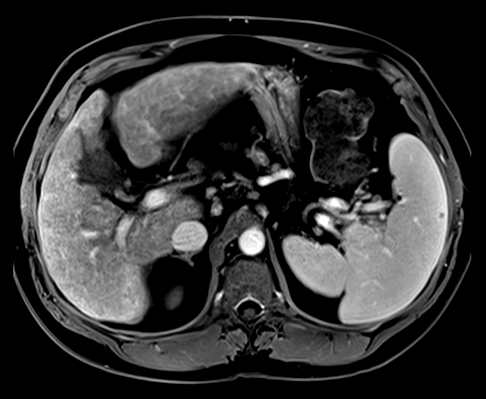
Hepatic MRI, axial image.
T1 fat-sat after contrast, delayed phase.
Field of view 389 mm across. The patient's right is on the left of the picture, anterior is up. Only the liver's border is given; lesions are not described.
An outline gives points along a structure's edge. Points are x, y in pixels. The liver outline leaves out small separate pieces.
The liver's border passes through (179, 64) (252, 64) (252, 73) (242, 91) (224, 101) (215, 112) (202, 122) (190, 138) (186, 148) (175, 161) (153, 167) (139, 167) (122, 151) (115, 151) (115, 148) (109, 144) (110, 139) (104, 129) (105, 122) (102, 120) (101, 109) (98, 131) (88, 142) (89, 150) (94, 161) (95, 183) (104, 193) (121, 203) (133, 202) (150, 194) (163, 191) (182, 194) (200, 212) (206, 225) (205, 239) (200, 241) (194, 250) (167, 256) (152, 271) (150, 297) (138, 318) (92, 318) (83, 312) (58, 286) (47, 261) (43, 226) (43, 187) (47, 157) (68, 120) (92, 96) (98, 92) (102, 93) (104, 103) (105, 98) (112, 92) (117, 92) (167, 67).